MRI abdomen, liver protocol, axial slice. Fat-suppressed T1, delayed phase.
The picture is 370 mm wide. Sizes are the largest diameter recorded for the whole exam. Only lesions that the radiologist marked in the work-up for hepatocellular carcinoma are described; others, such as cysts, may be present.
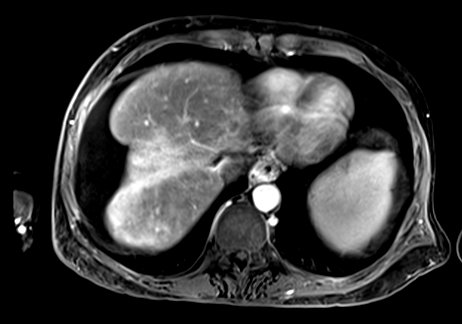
This patient had no HCC. Known cirrhosis.